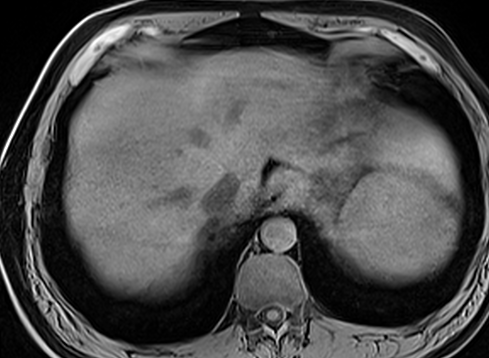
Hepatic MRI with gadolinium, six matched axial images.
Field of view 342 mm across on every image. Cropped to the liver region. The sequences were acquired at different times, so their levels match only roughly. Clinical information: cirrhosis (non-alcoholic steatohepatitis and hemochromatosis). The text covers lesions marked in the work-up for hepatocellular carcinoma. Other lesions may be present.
Image 1 of 6: Pre-contrast T1 with fat suppression.
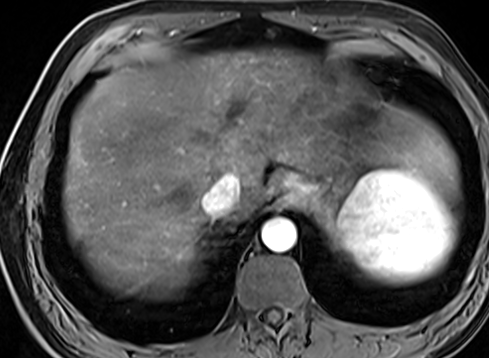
Image 2 of 6: Fat-suppressed T1, arterial phase.
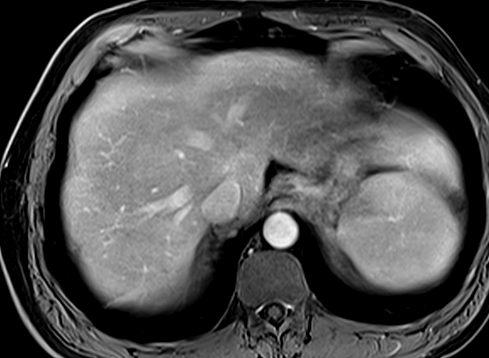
Image 3 of 6: T1 fat-sat after contrast, portal venous phase.
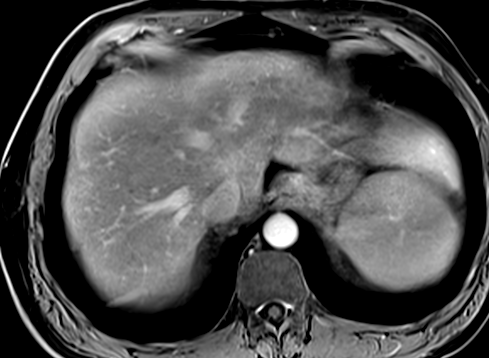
Image 4 of 6: T1 fat-sat after contrast, delayed phase.
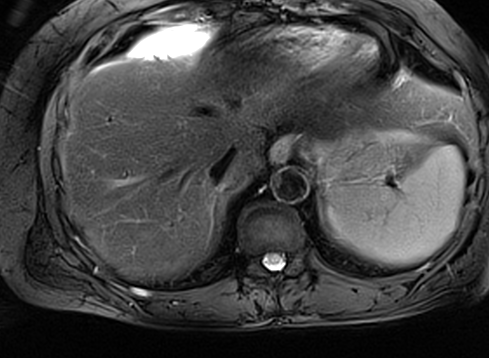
Image 5 of 6: Fat-suppressed T2.
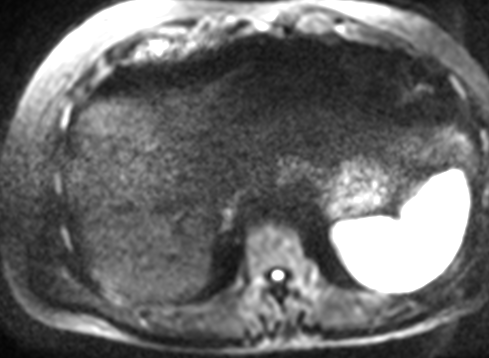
Image 6 of 6: DWI at high b-value, b800.
Summary: This patient had no HCC.